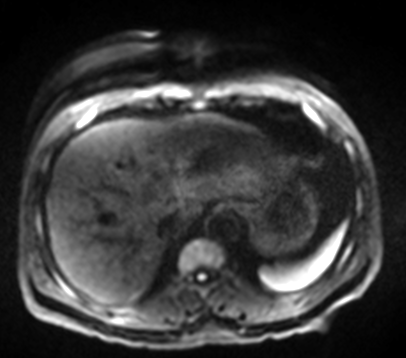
Hepatic MRI, axial image.
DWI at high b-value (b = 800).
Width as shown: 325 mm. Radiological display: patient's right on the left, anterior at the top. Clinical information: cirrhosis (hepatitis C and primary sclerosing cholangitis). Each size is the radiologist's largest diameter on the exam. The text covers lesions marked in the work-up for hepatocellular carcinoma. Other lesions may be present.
No hepatocellular carcinoma was diagnosed in this patient.